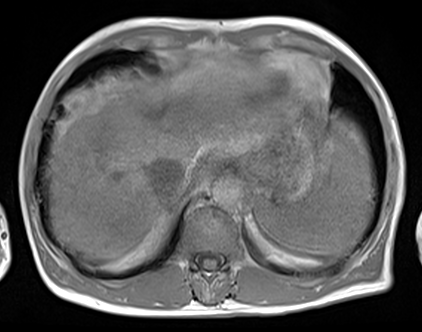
Hepatic MRI, dual-echo T1, three levels, in-phase then opposed-phase.
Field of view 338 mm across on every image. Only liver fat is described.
1. T1 in-phase.
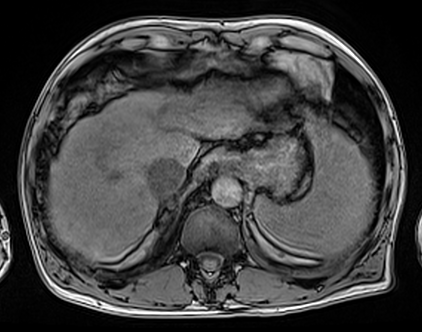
2. T1 out-of-phase.
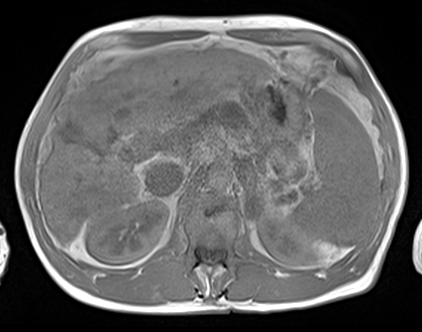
3. In-phase T1.
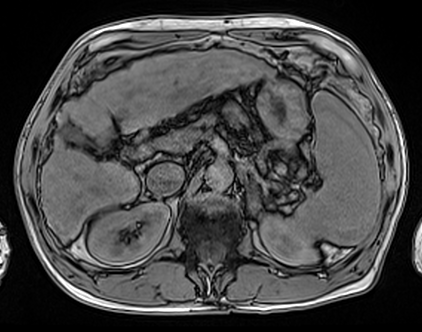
4. Opposed-phase T1.
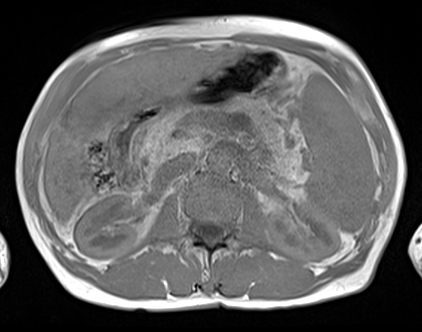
5. In-phase T1.
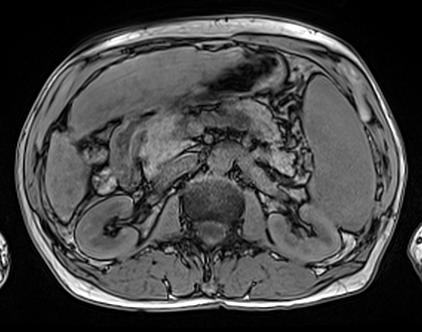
6. Opposed-phase T1.
Reading: There is no clear signal loss from in-phase to opposed-phase.
Conclusion: No hepatic steatosis was recorded.